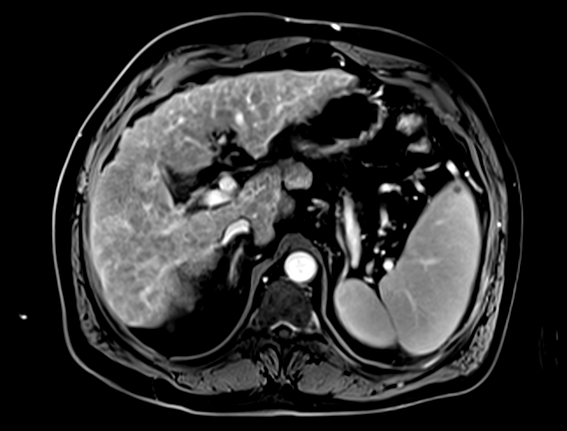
MRI of the liver, axial image.
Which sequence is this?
Delayed phase T1 with fat suppression.
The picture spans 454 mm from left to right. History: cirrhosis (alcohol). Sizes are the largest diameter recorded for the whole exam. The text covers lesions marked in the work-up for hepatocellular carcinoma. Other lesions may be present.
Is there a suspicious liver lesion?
A 48 mm observation in segment V is seen. It is brighter than the liver in the delayed phase. It is cut away from its widest part here. The radiologist also recorded an enhancing capsule in the delayed phase. Washout in the delayed phase was recorded for this lesion but is not obvious on this image.
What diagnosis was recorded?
With all sequences, the radiologist's category is LR-5, definitely HCC. Tissue diagnosis: well differentiated HCC.